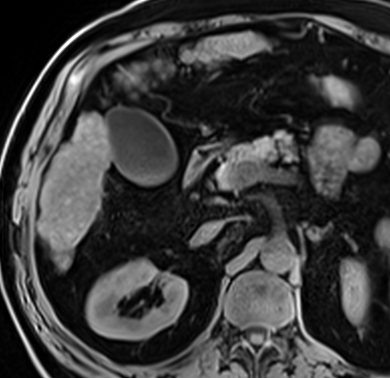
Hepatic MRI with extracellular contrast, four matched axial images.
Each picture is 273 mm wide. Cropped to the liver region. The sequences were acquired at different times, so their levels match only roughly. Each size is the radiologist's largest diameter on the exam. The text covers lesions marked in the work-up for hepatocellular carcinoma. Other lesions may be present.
1. Unenhanced T1 fat-sat. The 4.8 cm lesion in segment 5 has no correlate on pre-contrast T1.
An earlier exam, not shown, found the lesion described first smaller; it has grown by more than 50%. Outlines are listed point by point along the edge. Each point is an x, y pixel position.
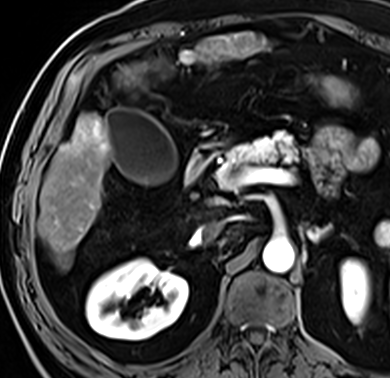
2. Arterial phase T1 with fat suppression. The lesion shows arterial phase hyperenhancement. Outline of the lesion: 96,120 101,125 101,133 108,146 107,153 102,161 94,159 88,153 70,153 62,149 64,144 84,140 91,133.
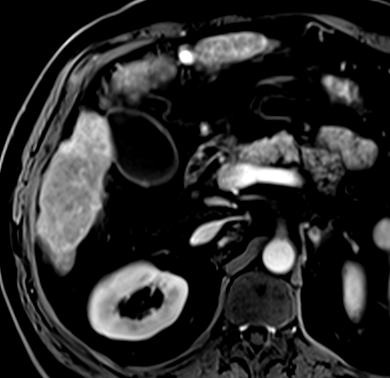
3. Portal venous phase T1 with fat suppression. The lesion is brighter than the liver in the portal venous phase and is bordered by an enhancing capsule. Outline of the lesion: 96,118 102,120 105,127 107,135 106,153 80,155 76,151 68,153 62,151 61,145 64,142 82,140 87,133 90,122.
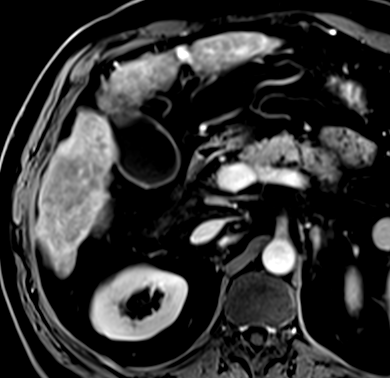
4. T1 fat-sat after contrast, delayed phase. The lesion is brighter than the liver in the delayed phase. The outline of the lesion runs through 98,120 105,123 113,145 113,160 108,165 100,163 88,153 70,157 62,151 62,142 84,140 93,131.
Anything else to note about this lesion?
The radiologist also recorded washout, which is hard to see on these images.
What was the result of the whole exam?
4.8 cm segment 5 lesion. Major features: arterial phase hyperenhancement, washout, an enhancing capsule and threshold growth. LR-5, definitely HCC. Biopsy: well differentiated hepatocellular carcinoma.